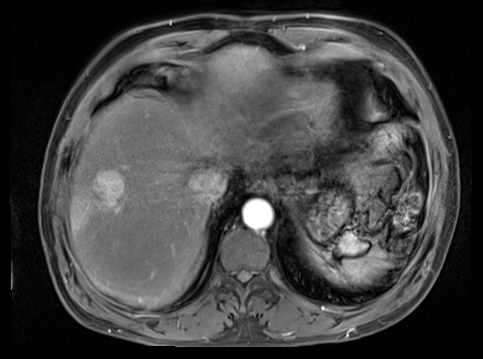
Hepatic MRI, transverse image.
Arterial phase T1 with fat suppression.
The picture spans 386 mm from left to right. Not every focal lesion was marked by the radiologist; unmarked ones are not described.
- Findings: There is a 37 mm lesion in segment VIII. It shows arterial phase hyperenhancement.
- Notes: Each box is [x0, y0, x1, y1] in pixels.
- Position: Bounding box of the lesion: [94, 172, 123, 205].
- Impression: Reading of the full exam: LR-5, definitely HCC. Biopsy: moderately differentiated hepatocellular carcinoma.